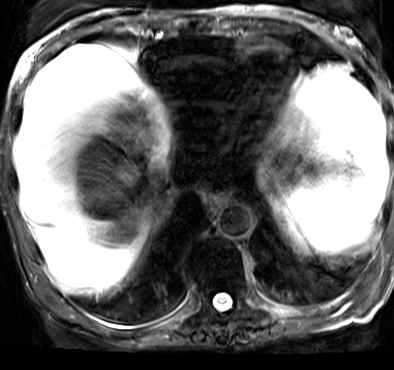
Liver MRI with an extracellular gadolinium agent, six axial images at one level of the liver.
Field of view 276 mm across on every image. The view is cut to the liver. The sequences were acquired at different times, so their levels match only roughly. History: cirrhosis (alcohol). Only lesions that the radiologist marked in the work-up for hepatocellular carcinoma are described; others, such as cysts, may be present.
Image 1 of 6: T2 fat-sat.
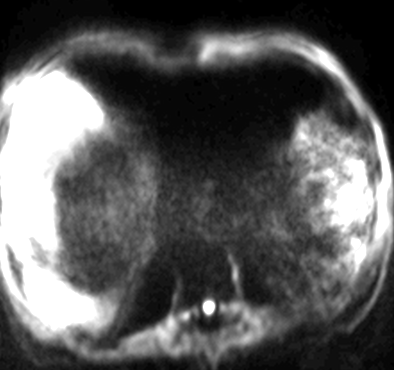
Image 2 of 6: Diffusion-weighted, high b-value (b = 600 s/mm²).
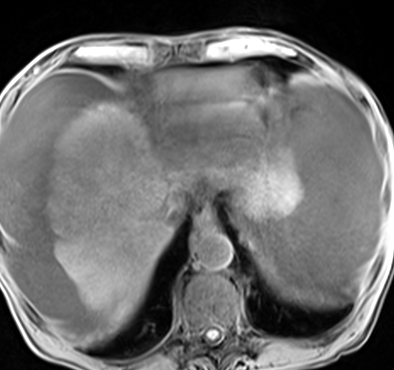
Image 3 of 6: Pre-contrast T1 with fat suppression.
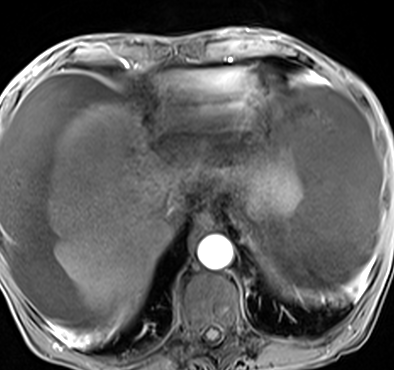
Image 4 of 6: Fat-suppressed T1, arterial phase.
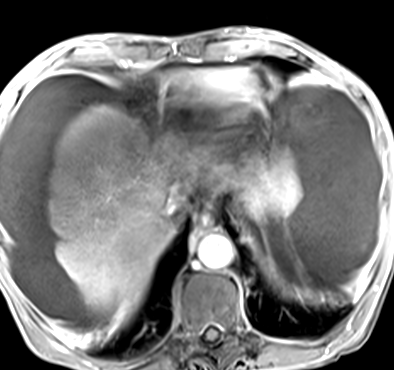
Image 5 of 6: Fat-suppressed T1, portal venous phase.
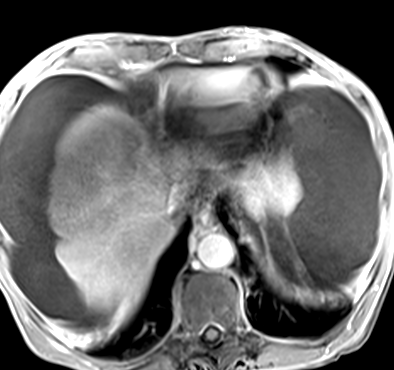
Image 6 of 6: T1 fat-sat after contrast, delayed phase.
Impression: This patient had no HCC.